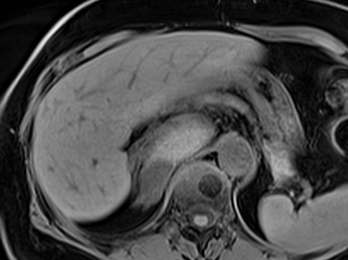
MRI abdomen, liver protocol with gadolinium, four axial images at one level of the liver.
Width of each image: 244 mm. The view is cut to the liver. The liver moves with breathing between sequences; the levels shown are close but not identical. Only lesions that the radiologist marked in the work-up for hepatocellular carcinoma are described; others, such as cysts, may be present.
(1/4) Unenhanced T1 fat-sat.
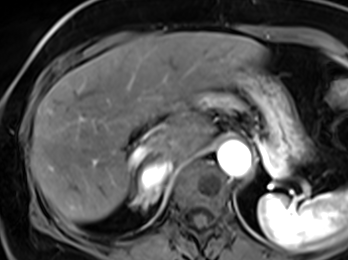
(2/4) Arterial phase T1 with fat suppression.
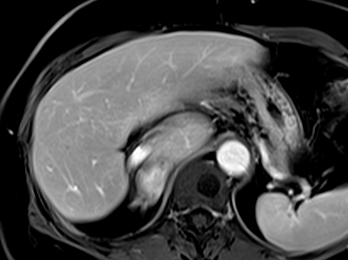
(3/4) Portal venous phase T1 with fat suppression.
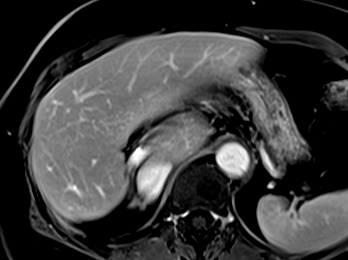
(4/4) Delayed phase T1 with fat suppression.
IMPRESSION: This patient had no HCC. Chronic liver disease without cirrhosis.